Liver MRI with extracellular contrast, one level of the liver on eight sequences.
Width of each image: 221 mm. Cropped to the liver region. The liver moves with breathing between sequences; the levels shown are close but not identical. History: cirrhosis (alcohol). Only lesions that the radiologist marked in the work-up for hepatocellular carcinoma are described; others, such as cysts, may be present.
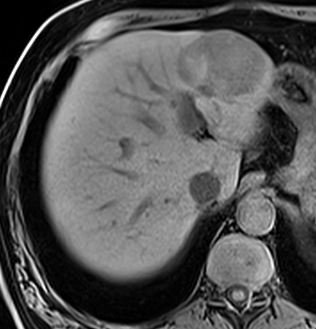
(1/8) Fat-suppressed T1 before contrast. A mass of 6.2 cm in segments II and III has low signal on pre-contrast T1.
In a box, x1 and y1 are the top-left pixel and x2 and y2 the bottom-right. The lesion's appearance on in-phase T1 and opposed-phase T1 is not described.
The mass lies within x1=183 y1=30 x2=268 y2=94.
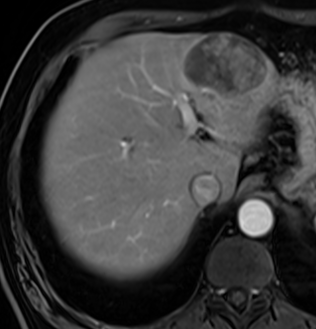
(2/8) Fat-suppressed T1, arterial phase. The mass is darker than the liver in the arterial phase. Position of the mass: x1=182 y1=34 x2=266 y2=97.
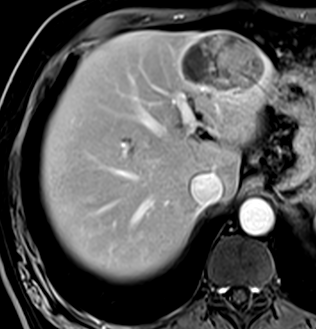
(3/8) T1 fat-sat after contrast, portal venous phase. The mass washes out in the portal venous phase. The mass lies within x1=184 y1=31 x2=269 y2=96.
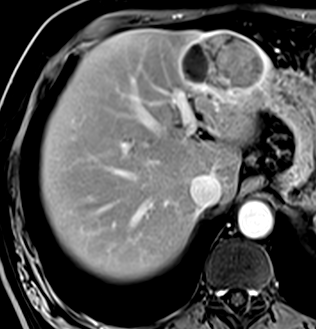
(4/8) Delayed phase T1 with fat suppression. The mass washes out in the delayed phase and is bordered by an enhancing capsule. Bounding box of the mass: x1=184 y1=34 x2=269 y2=99.
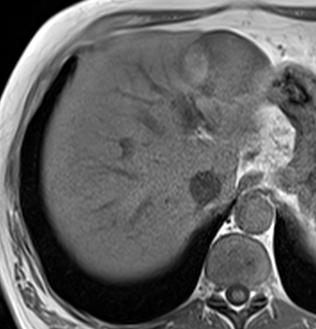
(5/8) In-phase T1.
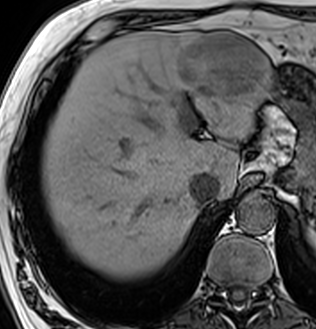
(6/8) T1 out-of-phase.
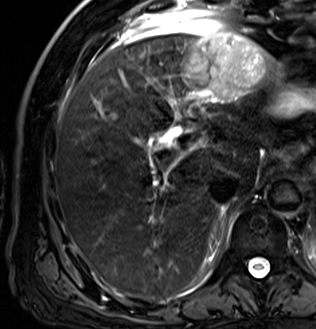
(7/8) Fat-suppressed T2. The mass is brighter than the liver on T2. The mass lies within x1=183 y1=33 x2=266 y2=101.
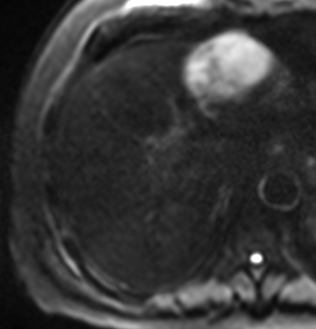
(8/8) Diffusion-weighted, high b-value (b = 600 s/mm²). The mass is much brighter than the liver on high b-value diffusion. The mass lies within x1=184 y1=31 x2=272 y2=101.
Findings: The radiologist also recorded arterial phase hyperenhancement, which is hard to see on these images.
Impression: 6.2 cm mass in segments II and III. Major features: arterial phase hyperenhancement, washout and an enhancing capsule. Also recorded: mosaic architecture and necrosis. LR-5 (definitely HCC). Diagnosed as hepatocellular carcinoma on imaging.